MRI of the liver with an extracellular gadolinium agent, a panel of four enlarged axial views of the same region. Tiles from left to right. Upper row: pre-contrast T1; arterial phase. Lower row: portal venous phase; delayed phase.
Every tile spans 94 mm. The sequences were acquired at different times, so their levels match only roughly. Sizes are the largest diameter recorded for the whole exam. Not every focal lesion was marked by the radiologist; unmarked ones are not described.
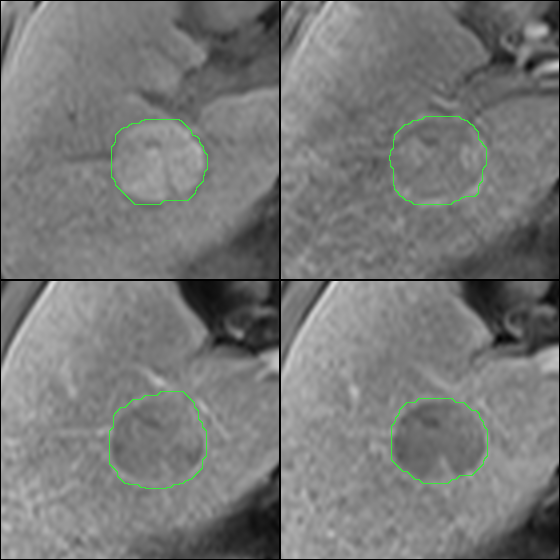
There is a lesion of 34 mm in segment V. It is brighter than the liver on pre-contrast T1. It has nearly the same signal as the liver in the arterial phase. It is darker than the liver in the portal venous phase (washout). It is darker than the liver in the delayed phase (washout). The radiologist also recorded an enhancing capsule. Arterial phase hyperenhancement was recorded for this lesion but is not obvious on these views.
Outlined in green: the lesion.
Further features on the exam: nodule-in-nodule architecture and fat in the lesion. LI-RADS LR-5. Biopsy: well differentiated hepatocellular carcinoma.